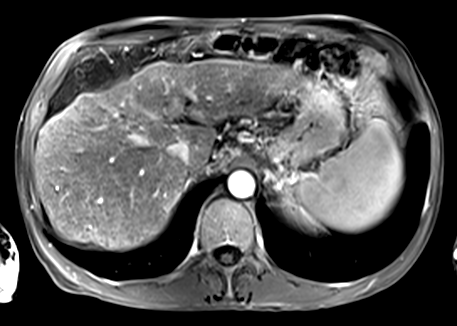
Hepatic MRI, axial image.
Fat-suppressed T1, portal venous phase.
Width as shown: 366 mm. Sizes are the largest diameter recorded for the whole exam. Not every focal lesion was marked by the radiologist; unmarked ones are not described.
Conclusion: No hepatocellular carcinoma was diagnosed in this patient. The liver is cirrhotic.